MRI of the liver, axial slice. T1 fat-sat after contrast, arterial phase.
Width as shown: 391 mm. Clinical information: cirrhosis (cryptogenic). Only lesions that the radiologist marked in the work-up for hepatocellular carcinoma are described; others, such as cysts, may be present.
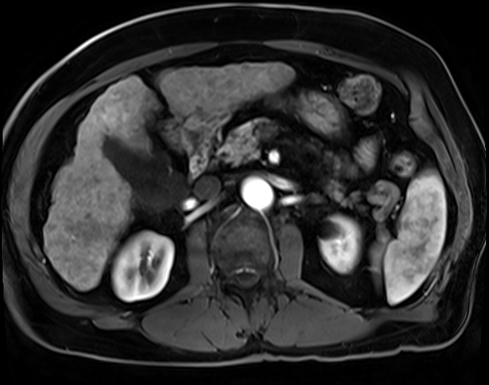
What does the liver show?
A lesion of 45 mm in segment 4 is seen. It enhances more than the liver in the arterial phase. It is cut away from its widest part here.
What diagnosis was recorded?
Reading of the full exam: LR-5, definitely HCC. Diagnosed as hepatocellular carcinoma on imaging.